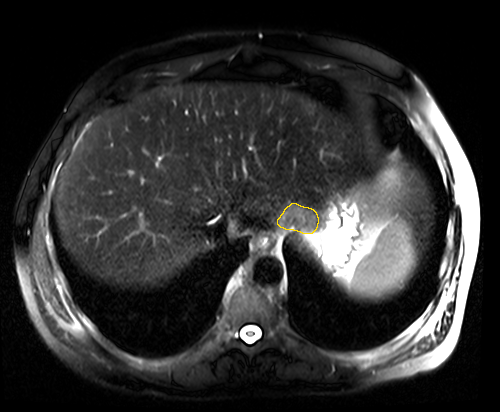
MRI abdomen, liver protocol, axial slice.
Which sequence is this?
T2 fat-sat.
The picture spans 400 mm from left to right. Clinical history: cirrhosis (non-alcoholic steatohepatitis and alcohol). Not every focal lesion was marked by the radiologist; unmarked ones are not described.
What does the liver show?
Nodule of 28 mm in segment 2. It is hyperintense on T2.
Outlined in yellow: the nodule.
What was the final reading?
With all sequences, the radiologist's category is LR-5 (definitely HCC). Diagnosed as hepatocellular carcinoma on imaging.